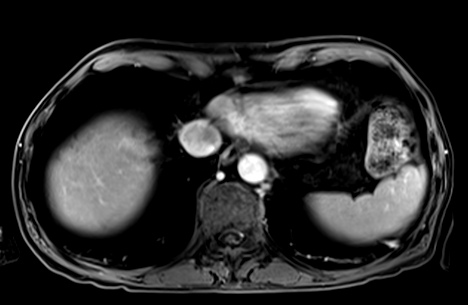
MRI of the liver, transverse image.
T1 fat-sat after contrast, delayed phase.
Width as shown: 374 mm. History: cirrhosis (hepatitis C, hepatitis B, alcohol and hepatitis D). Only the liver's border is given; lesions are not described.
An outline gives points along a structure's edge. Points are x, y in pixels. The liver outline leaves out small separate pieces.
Liver outline: 115,114 131,115 151,127 159,158 153,169 151,187 147,199 136,218 127,226 124,226 115,232 83,232 78,230 69,221 69,219 54,206 47,194 47,178 50,173 53,159 59,148 67,139 84,123 92,118 111,117.